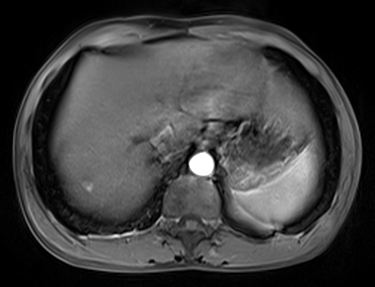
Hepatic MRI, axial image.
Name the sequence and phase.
Fat-suppressed T1, arterial phase.
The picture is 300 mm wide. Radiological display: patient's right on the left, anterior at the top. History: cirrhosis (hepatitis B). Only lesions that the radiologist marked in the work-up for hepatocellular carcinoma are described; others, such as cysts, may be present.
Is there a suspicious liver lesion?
This image shows a 10 mm nodule in segment 7. It is brighter than the liver in the arterial phase.
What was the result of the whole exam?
Reading of the full exam: LI-RADS category LR-5 (definitely HCC). Diagnosed as hepatocellular carcinoma on imaging.